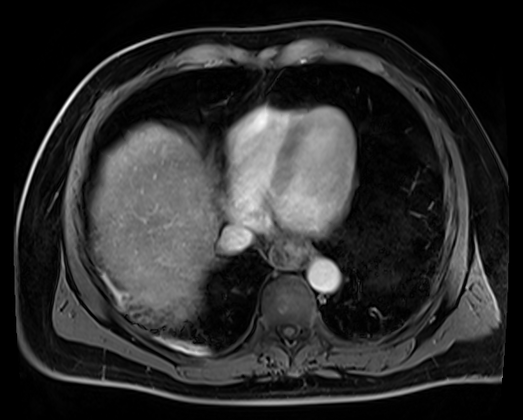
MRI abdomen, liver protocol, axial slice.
Arterial phase T1 with fat suppression.
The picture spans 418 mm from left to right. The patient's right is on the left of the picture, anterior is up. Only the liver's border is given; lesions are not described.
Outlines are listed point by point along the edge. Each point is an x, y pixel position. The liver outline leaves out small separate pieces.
Liver outline: (150, 127) (157, 127) (155, 128) (176, 135) (192, 150) (201, 168) (210, 205) (207, 252) (204, 262) (182, 298) (173, 305) (166, 307) (153, 306) (120, 277) (103, 252) (97, 225) (98, 203) (103, 189) (104, 178) (109, 161) (137, 132).